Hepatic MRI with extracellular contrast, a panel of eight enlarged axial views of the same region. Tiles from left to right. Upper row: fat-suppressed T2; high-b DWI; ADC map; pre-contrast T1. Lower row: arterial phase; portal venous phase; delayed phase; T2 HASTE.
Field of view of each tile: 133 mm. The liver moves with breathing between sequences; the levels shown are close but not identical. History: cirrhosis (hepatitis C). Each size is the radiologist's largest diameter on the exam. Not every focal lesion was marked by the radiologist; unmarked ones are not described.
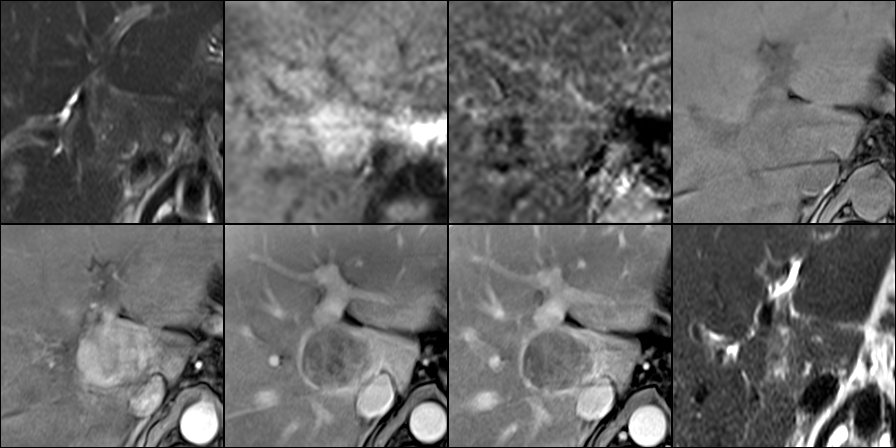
FINDINGS: There is a 70 mm lesion in segment I. It is mildly hyperintense on T2. It can be seen on the ADC map. It has nearly the same signal as the liver on pre-contrast T1. It shows arterial phase hyperenhancement. It shows washout in the portal venous phase and is bordered by an enhancing capsule. It is darker than the liver in the delayed phase (washout).
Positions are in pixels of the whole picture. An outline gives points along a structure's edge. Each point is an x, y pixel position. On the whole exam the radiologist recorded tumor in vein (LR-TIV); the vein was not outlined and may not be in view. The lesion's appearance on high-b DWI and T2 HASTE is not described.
Outline of the lesion on the portal venous phase tile: 323,323 344,324 360,329 371,334 381,347 381,367 355,395 325,395 313,387 298,371 298,358 306,334.
IMPRESSION: 70 mm lesion in segment I. Also recorded: mosaic architecture. Recorded diagnosis: HCC.